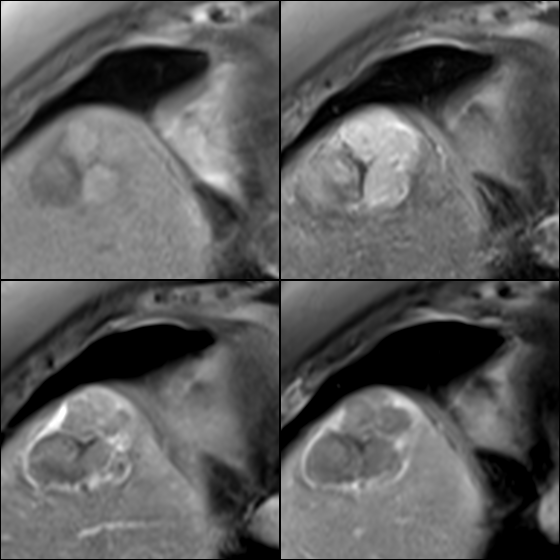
Liver MRI with gadolinium, a panel of four enlarged axial views of the same region.
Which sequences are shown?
Tiles from left to right. Upper row: pre-contrast T1; arterial phase. Lower row: portal venous phase; delayed phase.
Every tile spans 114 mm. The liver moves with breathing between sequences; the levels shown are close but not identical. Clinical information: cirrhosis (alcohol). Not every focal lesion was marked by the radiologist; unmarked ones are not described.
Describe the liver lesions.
A 57 mm lesion in segment 8 is seen. It has nearly the same signal as the liver on pre-contrast T1. It shows arterial phase hyperenhancement. It shows subtle washout in the portal venous phase and is bordered by an enhancing capsule. It washes out in the delayed phase.
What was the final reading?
57 mm segment 8 lesion. Major features: arterial phase hyperenhancement, washout and an enhancing capsule. Further features on the exam: mosaic architecture and fat in the lesion. LI-RADS category LR-5 (definitely HCC). Diagnosed as hepatocellular carcinoma on imaging.